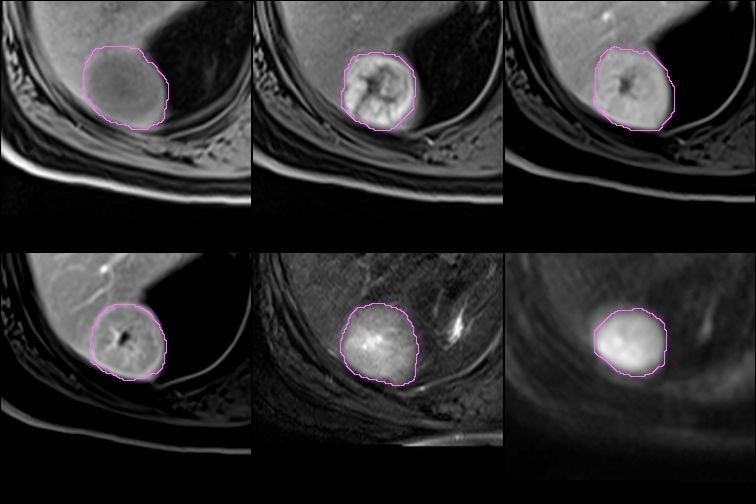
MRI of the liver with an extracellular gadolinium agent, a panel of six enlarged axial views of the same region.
Top row, left to right: pre-contrast T1; arterial phase; portal venous phase. Bottom row: delayed phase; fat-suppressed T2; high-b DWI.
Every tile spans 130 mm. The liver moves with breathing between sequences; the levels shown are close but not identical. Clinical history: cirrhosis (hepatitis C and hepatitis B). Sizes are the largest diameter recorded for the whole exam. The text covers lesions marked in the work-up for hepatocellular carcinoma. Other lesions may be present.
{"findings": "This image shows a 5.0 cm observation in segments VI and VII. It is hypointense on pre-contrast T1. It is hyperenhancing in the arterial phase. It remains hyperintense to the liver in the portal venous phase without washout. It does not wash out in the delayed phase and is bordered by an enhancing capsule. It has high signal on T2. It is markedly hyperintense on high b-value diffusion.",
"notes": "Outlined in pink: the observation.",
"impression": "Observation of 5.0 cm in segments VI and VII. Major LI-RADS features recorded: arterial phase hyperenhancement and an enhancing capsule. Further features on the exam: necrosis. LR-5, definitely HCC. Diagnosed as hepatocellular carcinoma on imaging."}